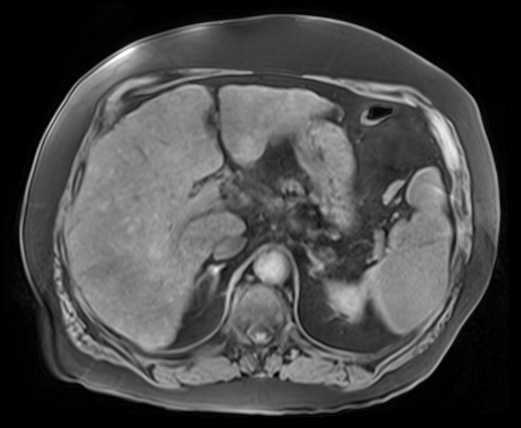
Hepatic MRI, transverse image.
Unenhanced T1 fat-sat.
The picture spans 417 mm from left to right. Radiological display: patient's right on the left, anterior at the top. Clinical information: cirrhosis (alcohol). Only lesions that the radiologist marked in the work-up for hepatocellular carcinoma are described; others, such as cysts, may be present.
FINDINGS: A segment 6 lesion is seen. It is brighter than the liver on pre-contrast T1. A lesion of 25 mm in segment 3 is seen. It is hyperintense on pre-contrast T1. It is cut away from its widest part here.
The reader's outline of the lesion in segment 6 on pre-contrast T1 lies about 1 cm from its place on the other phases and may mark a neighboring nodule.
Impression: Whole exam. The lesion in segment 3: LR-5, HCC by imaging.